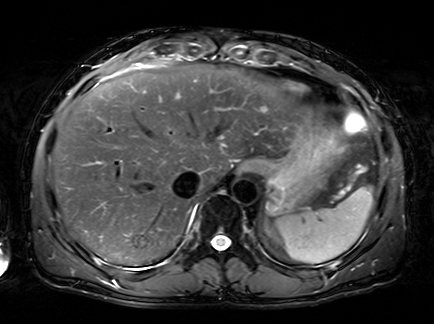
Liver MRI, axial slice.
T2 fat-sat.
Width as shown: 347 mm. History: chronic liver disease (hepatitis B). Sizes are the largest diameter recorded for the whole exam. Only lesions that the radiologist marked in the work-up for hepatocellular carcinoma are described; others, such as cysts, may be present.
IMPRESSION: No HCC was found on this exam.
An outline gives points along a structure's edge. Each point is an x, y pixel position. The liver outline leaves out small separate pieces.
The outline of the liver runs through (198, 66) (206, 66) (227, 71) (239, 71) (278, 89) (296, 106) (300, 112) (300, 119) (290, 144) (283, 155) (279, 156) (269, 156) (257, 153) (245, 155) (208, 188) (198, 194) (197, 186) (200, 181) (199, 175) (190, 170) (181, 173) (171, 185) (171, 191) (175, 195) (186, 199) (187, 208) (176, 235) (169, 246) (159, 254) (145, 261) (121, 261) (106, 256) (88, 245) (73, 233) (65, 220) (56, 193) (56, 143) (64, 118) (77, 100) (96, 87) (105, 83) (138, 72) (160, 72) (169, 69) (184, 69).